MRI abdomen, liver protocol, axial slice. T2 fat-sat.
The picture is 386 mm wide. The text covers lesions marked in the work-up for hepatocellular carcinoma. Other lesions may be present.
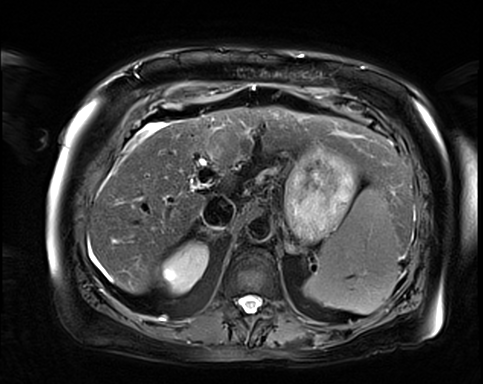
FINDINGS: This image shows a lesion of 44 mm in segment 4. It has nearly the same signal as the liver on T2.
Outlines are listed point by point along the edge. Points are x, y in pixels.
Outline of the lesion: 217,129 232,130 235,133 246,135 251,138 250,155 245,158 238,158 230,164 223,164 214,161 208,152 208,143.